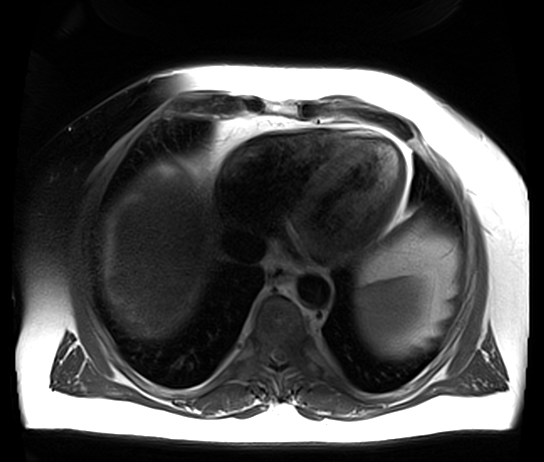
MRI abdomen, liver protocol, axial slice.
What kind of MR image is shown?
T2, fat suppression incomplete.
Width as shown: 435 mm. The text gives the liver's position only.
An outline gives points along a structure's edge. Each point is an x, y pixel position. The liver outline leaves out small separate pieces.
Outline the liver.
The liver's border passes through 165,175 185,175 196,184 197,200 199,202 199,211 201,213 199,233 196,237 196,242 192,246 191,252 184,263 182,263 174,273 153,285 136,287 130,285 123,278 116,266 116,241 118,239 121,217 135,195 144,188 145,185.